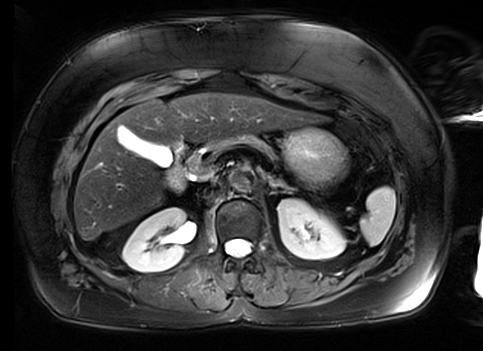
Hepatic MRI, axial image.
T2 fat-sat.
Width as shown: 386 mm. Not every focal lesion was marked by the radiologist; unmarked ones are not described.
IMPRESSION: No hepatocellular carcinoma was diagnosed in this patient. No cirrhosis was recorded.